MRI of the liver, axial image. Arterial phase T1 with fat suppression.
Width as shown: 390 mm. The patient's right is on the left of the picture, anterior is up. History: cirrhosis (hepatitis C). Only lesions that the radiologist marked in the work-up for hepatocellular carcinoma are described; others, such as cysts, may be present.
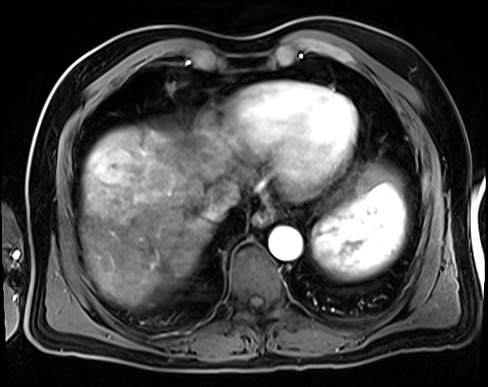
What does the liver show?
There is a lesion of 70 mm in segment VIII. It enhances more than the liver in the arterial phase.
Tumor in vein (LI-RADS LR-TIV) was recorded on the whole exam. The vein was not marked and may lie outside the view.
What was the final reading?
Recorded as hepatocellular carcinoma.